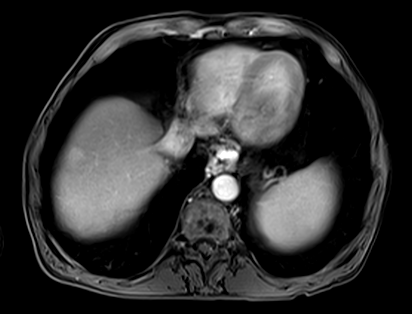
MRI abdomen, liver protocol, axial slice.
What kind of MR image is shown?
T1 fat-sat after contrast, portal venous phase.
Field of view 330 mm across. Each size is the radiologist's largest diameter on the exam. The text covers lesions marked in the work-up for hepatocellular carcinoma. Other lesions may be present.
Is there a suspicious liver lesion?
A 1.2 cm segment 7 nodule is seen. It shows no washout in the portal venous phase and has no enhancing capsule.